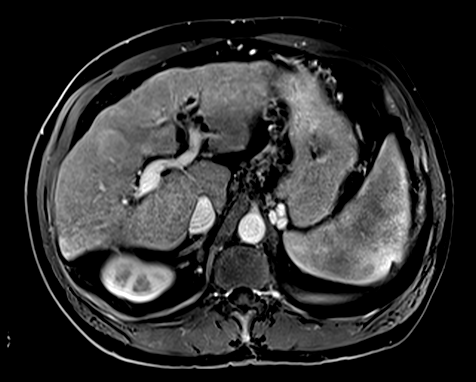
Hepatic MRI, axial image.
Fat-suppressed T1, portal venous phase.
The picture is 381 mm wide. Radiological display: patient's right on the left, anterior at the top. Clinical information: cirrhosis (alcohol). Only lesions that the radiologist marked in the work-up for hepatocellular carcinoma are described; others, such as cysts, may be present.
- Findings: 28 mm nodule in segment 8. It does not wash out in the portal venous phase. The radiologist also recorded an enhancing capsule in the portal venous phase.
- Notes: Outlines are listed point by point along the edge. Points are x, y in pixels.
- Position: Outline of the nodule: 107,130 120,132 125,139 126,150 120,156 115,154 104,154 99,149 99,141 101,136.
- Impression: On the whole exam it was read as LR-5, definitely HCC. HCC by imaging criteria.